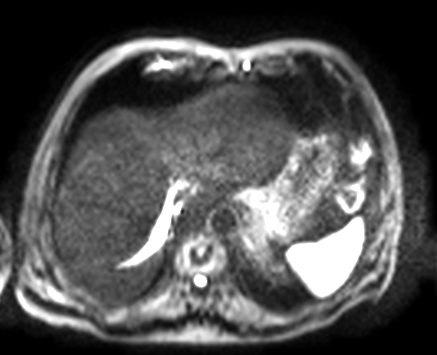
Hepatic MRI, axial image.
Diffusion-weighted, high b-value (b = 800 s/mm²).
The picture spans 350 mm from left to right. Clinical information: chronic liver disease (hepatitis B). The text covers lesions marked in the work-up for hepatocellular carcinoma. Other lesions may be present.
No hepatocellular carcinoma was diagnosed in this patient.